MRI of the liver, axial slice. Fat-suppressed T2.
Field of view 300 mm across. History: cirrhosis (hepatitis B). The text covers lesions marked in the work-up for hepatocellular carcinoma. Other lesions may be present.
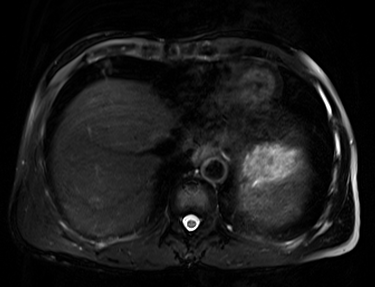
There is a 1.0 cm lesion in segment VII. It is visible on T2.
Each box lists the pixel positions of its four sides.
Bounding box of the lesion: left=90, top=198, right=101, bottom=207. On the whole exam it was read as LI-RADS category LR-5 (definitely HCC). Diagnosed as hepatocellular carcinoma on imaging.